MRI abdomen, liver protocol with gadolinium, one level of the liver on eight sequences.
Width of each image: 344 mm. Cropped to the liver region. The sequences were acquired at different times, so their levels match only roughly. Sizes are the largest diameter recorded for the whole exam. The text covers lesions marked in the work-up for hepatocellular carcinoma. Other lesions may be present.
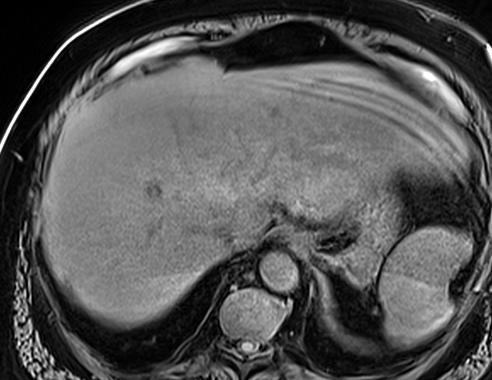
(1/8) Pre-contrast T1 with fat suppression.
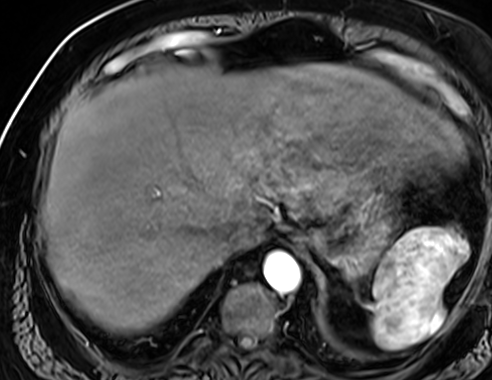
(2/8) Arterial phase, first of three in one breath-hold.
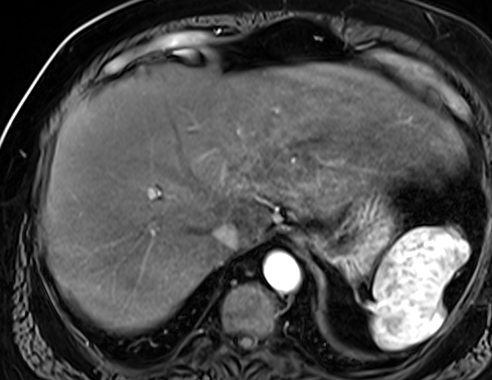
(3/8) Second of three arterial acquisitions.
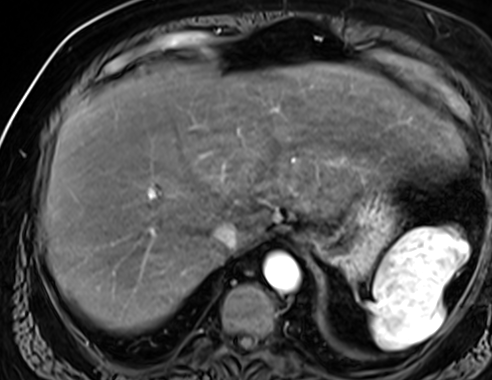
(4/8) Third of three arterial acquisitions.
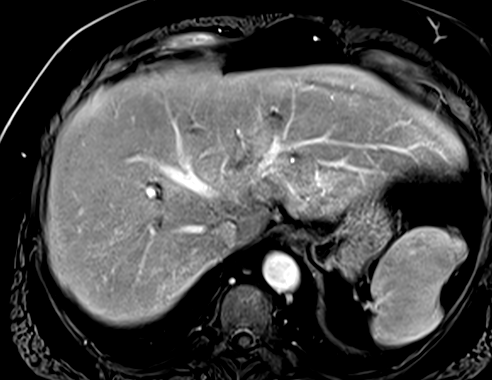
(5/8) T1 fat-sat after contrast, portal venous phase.
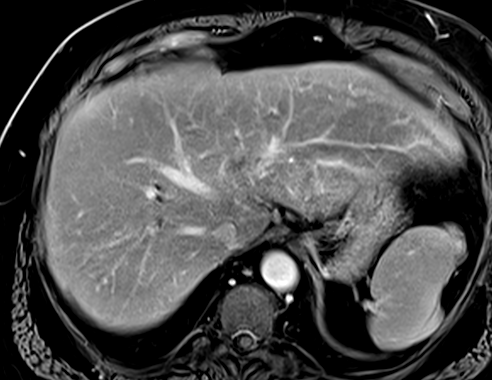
(6/8) Delayed phase T1 with fat suppression.
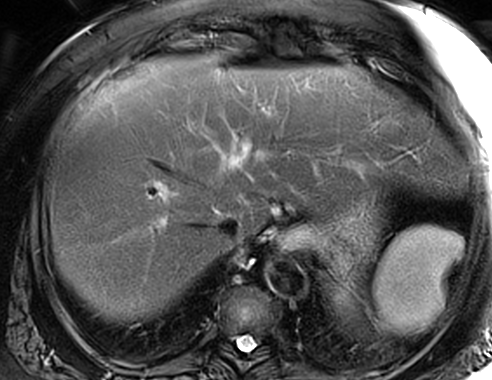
(7/8) T2 fat-sat.
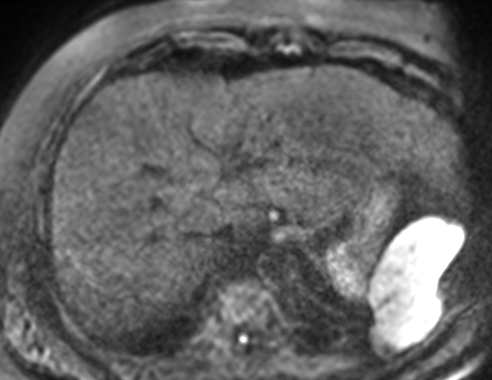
(8/8) DWI at high b-value, b800.
No hepatocellular carcinoma was diagnosed in this patient. No cirrhosis was recorded.